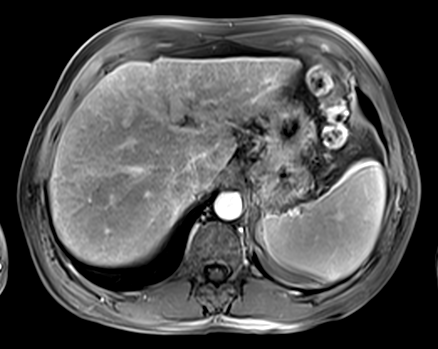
MRI of the liver, axial image.
Fat-suppressed T1, delayed phase.
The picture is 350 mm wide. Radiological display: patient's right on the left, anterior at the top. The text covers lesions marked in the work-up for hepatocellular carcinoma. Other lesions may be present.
There is a 32 mm segment 7 lesion. It is about isointense to the liver in the delayed phase and has an enhancing capsule. The radiologist also recorded washout in the delayed phase, which is at most subtle on this image.